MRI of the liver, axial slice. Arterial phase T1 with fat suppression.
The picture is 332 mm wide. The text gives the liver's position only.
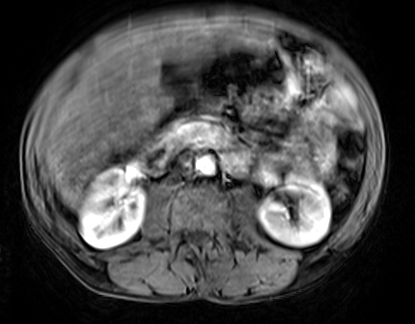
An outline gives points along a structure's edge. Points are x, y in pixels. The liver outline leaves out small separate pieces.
The outline of the liver runs through (203, 35) (230, 36) (223, 41) (209, 43) (203, 48) (194, 51) (169, 52) (160, 56) (156, 63) (154, 80) (148, 91) (148, 99) (157, 107) (153, 115) (140, 124) (124, 140) (117, 144) (105, 145) (96, 158) (78, 175) (75, 190) (72, 193) (68, 192) (55, 161) (54, 140) (63, 120) (84, 90) (89, 80) (103, 66) (133, 48) (164, 40).